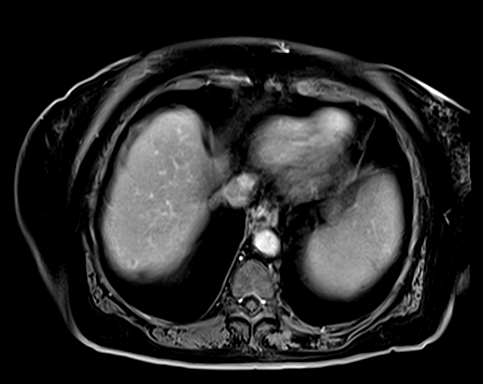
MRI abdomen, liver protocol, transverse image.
Portal venous phase T1 with fat suppression.
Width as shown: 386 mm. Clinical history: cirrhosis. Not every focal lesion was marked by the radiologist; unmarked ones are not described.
There is a 12 mm observation in segment 7. It has nearly the same signal as the liver in the portal venous phase and has an enhancing capsule.
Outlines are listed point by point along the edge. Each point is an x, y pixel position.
The outline of the observation runs through 131,258 137,262 135,267 129,267 129,261. Reading of the full exam: LR-4 (probably HCC). The radiologist's working diagnosis was a dysplastic nodule.